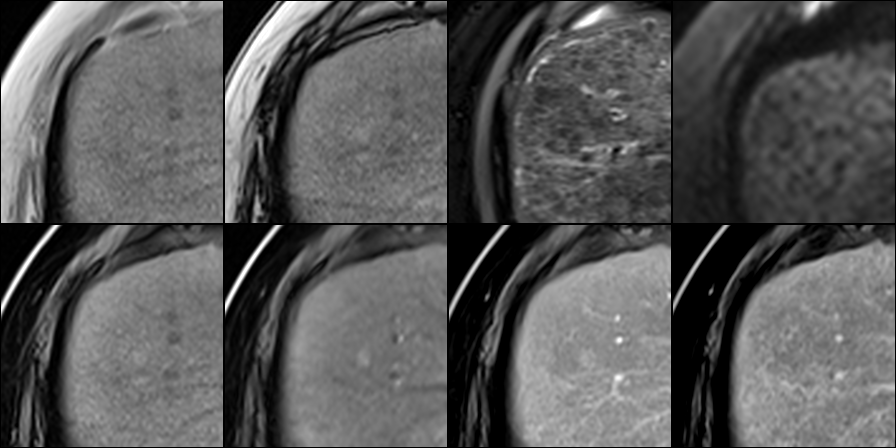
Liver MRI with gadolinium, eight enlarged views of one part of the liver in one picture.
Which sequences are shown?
Tiles from left to right. Upper row: in-phase T1; opposed-phase T1; fat-suppressed T2; high-b DWI. Lower row: pre-contrast T1; arterial phase; portal venous phase; delayed phase.
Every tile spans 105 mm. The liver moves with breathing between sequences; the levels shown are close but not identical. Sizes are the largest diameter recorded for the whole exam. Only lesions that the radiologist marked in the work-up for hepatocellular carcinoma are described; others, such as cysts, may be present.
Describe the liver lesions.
A nodule of 9 mm in segment 8 is seen. It is slightly brighter than the liver on pre-contrast T1. It is hyperintense in the arterial phase. It does not wash out in the portal venous phase and shows no capsule. It cannot be told from the liver on T2, on high b-value diffusion or in the delayed phase.
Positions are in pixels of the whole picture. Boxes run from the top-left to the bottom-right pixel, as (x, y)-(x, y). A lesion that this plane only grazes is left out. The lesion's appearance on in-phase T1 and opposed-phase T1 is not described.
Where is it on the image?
Position of the nodule on the portal venous phase tile: (579, 350)-(596, 367). Position of the nodule on the arterial phase tile: (358, 349)-(369, 366).
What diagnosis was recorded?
Nodule of 9 mm in segment 8. LI-RADS category LR-3 (intermediate probability of malignancy). Recorded as a presumed dysplastic nodule; not diagnosed as HCC.